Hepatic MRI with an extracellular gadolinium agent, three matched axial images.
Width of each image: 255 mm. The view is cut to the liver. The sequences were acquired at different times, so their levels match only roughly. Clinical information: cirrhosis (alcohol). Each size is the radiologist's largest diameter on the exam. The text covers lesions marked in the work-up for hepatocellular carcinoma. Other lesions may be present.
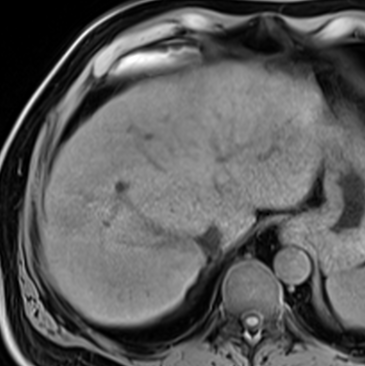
Image 1: Unenhanced T1 fat-sat.
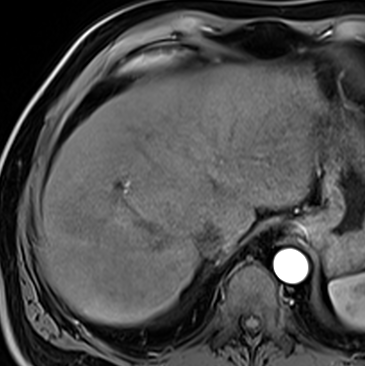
Image 2: T1 fat-sat after contrast, arterial phase.
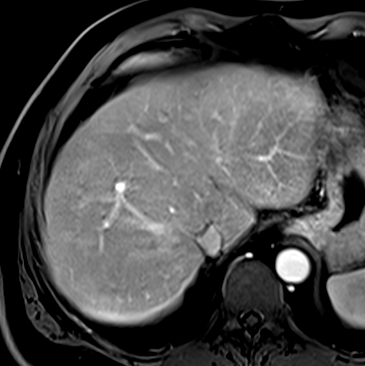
Image 3: Fat-suppressed T1, portal venous phase.
Summary: No HCC was found on this exam.